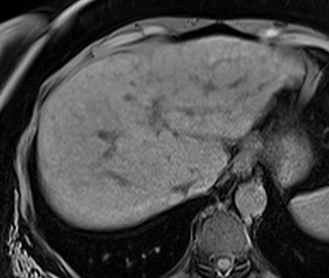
MRI abdomen, liver protocol with an extracellular gadolinium agent, seven matched axial images.
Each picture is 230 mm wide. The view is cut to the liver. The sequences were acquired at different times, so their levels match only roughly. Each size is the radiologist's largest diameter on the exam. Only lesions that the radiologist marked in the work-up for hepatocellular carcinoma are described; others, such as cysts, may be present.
Image 1: Fat-suppressed T1 before contrast.
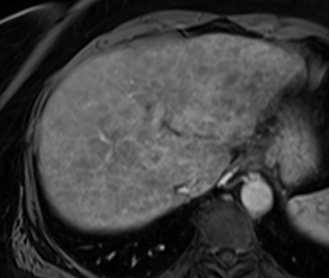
Image 2: T1 fat-sat, early after contrast.
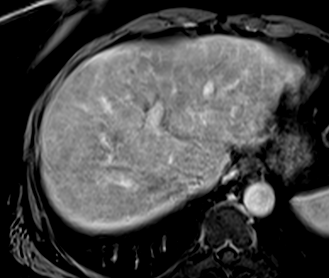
Image 3: Portal venous phase T1 with fat suppression.
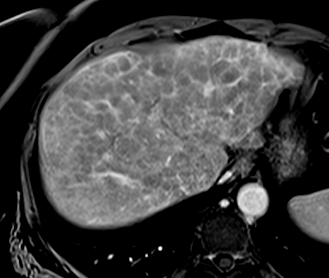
Image 4: Delayed phase T1 with fat suppression.
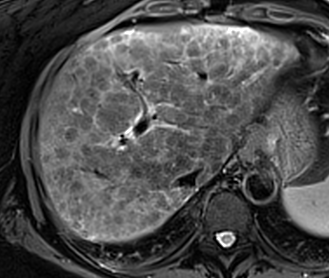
Image 5: T2 fat-sat.
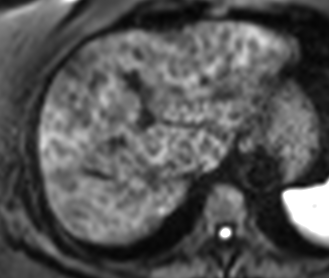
Image 6: DWI at high b-value (b = 800 s/mm²).
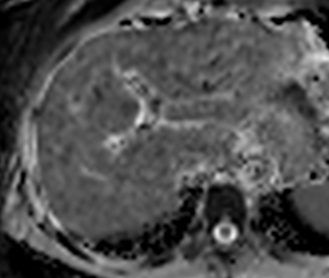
Image 7: ADC map.
Summary: This patient had no HCC. Known cirrhosis.